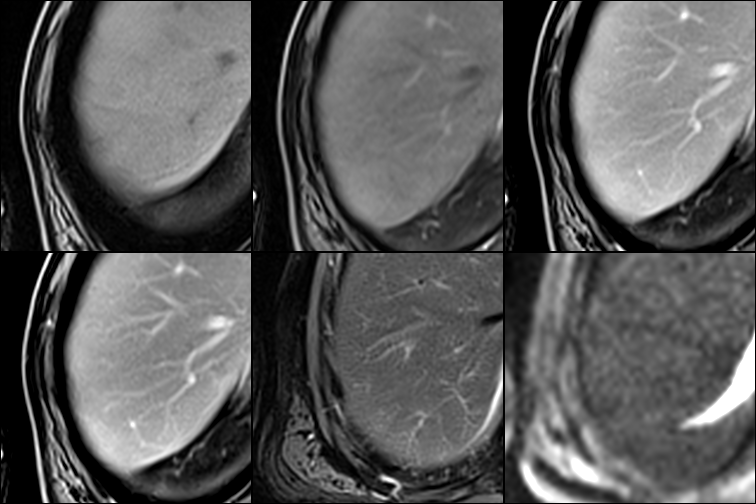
Hepatic MRI with an extracellular gadolinium agent, a panel of six enlarged axial views of the same region.
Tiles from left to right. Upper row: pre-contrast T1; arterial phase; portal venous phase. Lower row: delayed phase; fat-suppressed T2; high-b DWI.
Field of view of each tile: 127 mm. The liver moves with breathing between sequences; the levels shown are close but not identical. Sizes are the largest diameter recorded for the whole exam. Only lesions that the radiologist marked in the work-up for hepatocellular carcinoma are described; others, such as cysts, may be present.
IMPRESSION: No HCC was found on this exam. No cirrhosis was recorded.